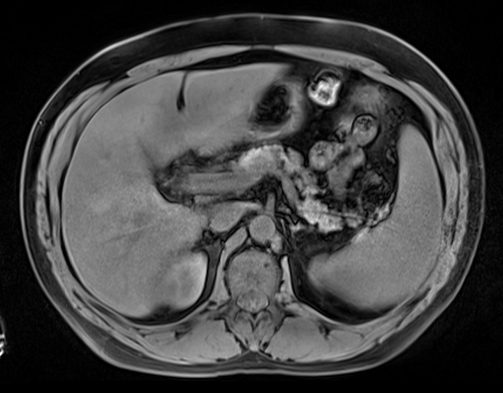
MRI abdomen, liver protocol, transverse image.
Unenhanced T1 fat-sat.
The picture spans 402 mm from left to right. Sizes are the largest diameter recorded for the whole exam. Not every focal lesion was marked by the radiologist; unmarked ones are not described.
24 mm observation in segment V. It is slightly brighter than the liver on pre-contrast T1.
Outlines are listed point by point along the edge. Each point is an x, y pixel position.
The outline of the observation runs through 98,192 104,193 109,197 110,206 103,211 95,212 89,204 89,197 90,195. With all sequences, the radiologist's category is LI-RADS LR-3. Recorded as a presumed dysplastic nodule; not diagnosed as HCC.